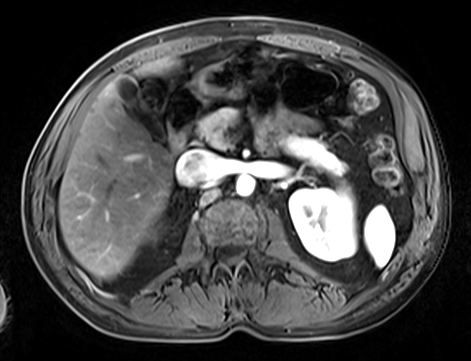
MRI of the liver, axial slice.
T1 fat-sat after contrast, arterial phase.
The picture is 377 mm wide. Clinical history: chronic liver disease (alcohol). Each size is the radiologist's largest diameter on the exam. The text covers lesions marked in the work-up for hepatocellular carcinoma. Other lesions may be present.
- Impression: No hepatocellular carcinoma was diagnosed in this patient.